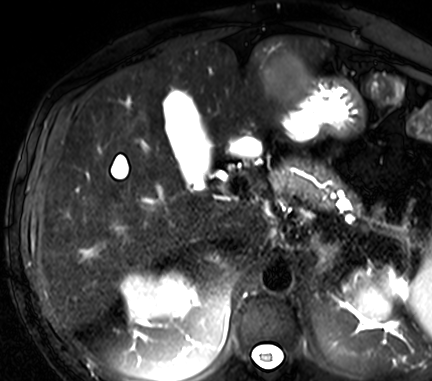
MRI abdomen, liver protocol with extracellular contrast, one level of the liver on six sequences.
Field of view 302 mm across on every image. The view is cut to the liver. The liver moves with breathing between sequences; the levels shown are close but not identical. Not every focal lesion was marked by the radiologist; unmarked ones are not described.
Image 1 of 6: T2 with fat suppression. A 4.2 cm lesion in segment III has high signal on T2.
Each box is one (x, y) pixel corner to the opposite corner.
The lesion lies within (263, 55) to (307, 97).
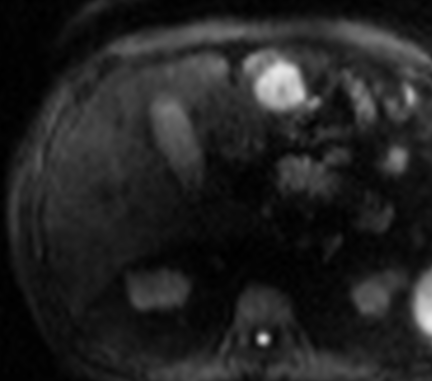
Image 2 of 6: DWI at high b-value, b800. The lesion is markedly hyperintense on high b-value diffusion. The lesion lies within (253, 64) to (303, 109).
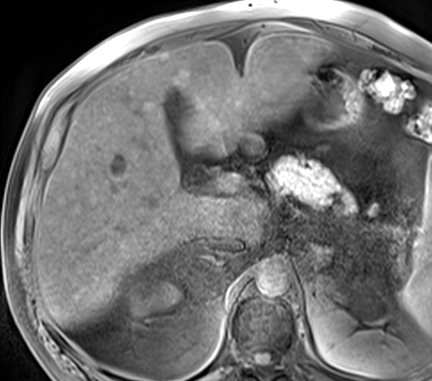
Image 3 of 6: Unenhanced T1 fat-sat. The lesion is about isointense to the liver on pre-contrast T1. Bounding box of the lesion: (262, 46) to (305, 93).
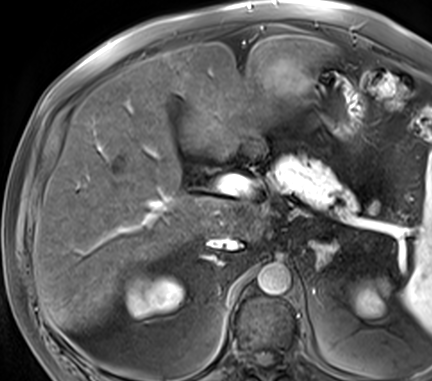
Image 4 of 6: T1 fat-sat after contrast, arterial phase. The lesion is hyperenhancing in the arterial phase. The lesion lies within (265, 62) to (310, 98).
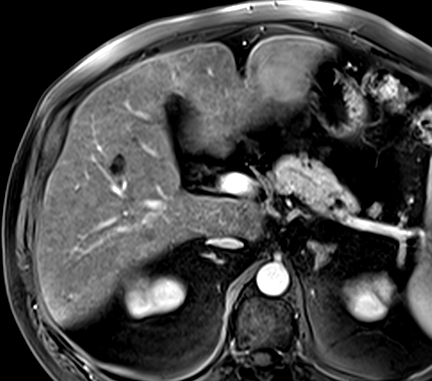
Image 5 of 6: Portal venous phase T1 with fat suppression. The lesion has nearly the same signal as the liver in the portal venous phase. Position of the lesion: (262, 54) to (307, 100).
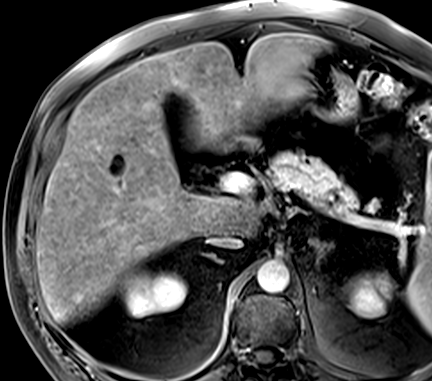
Image 6 of 6: Delayed phase T1 with fat suppression. The lesion is about isointense to the liver in the delayed phase. Bounding box of the lesion: (263, 51) to (307, 95).
{"findings": "The radiologist also recorded an enhancing capsule. Washout was recorded for this lesion and is subtle at most on these images.", "impression": "4.2 cm segment III lesion. LI-RADS LR-5. HCC by imaging criteria."}